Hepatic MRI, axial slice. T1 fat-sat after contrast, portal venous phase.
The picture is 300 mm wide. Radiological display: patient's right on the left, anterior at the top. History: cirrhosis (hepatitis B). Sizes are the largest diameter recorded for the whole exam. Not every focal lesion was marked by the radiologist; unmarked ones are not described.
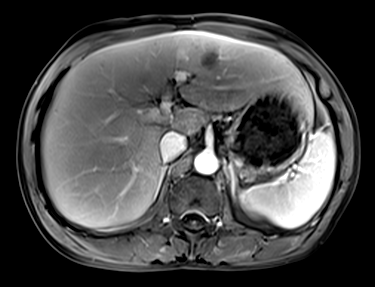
Observation of 1.2 cm in segment 2. It is brighter than the liver in the portal venous phase and shows no capsule. The radiologist also recorded washout in the portal venous phase, which is hard to see on this image. 1.8 cm observation in segment 2. It washes out in the portal venous phase. This slice passes off its center. The radiologist also recorded an enhancing capsule in the portal venous phase. Whole exam. The 12 mm observation in segment 2: LR-5, HCC by imaging. The 18 mm observation in segment 2: LR-5, HCC by imaging.